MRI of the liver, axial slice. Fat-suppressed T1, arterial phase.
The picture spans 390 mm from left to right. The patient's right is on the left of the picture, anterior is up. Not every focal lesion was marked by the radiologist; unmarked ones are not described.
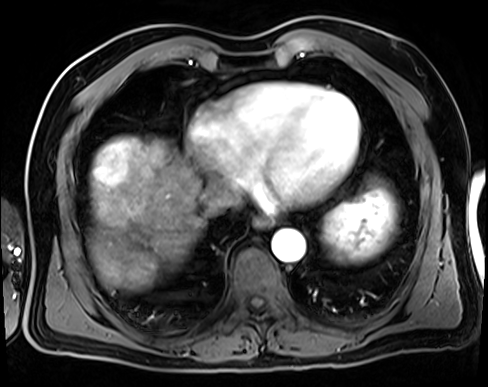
Reading: An observation of 7.0 cm in segment VIII is seen. It is hyperenhancing in the arterial phase.
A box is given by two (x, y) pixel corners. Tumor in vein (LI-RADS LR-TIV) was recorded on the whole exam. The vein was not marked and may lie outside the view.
Position of the observation: (95, 141)-(167, 190).